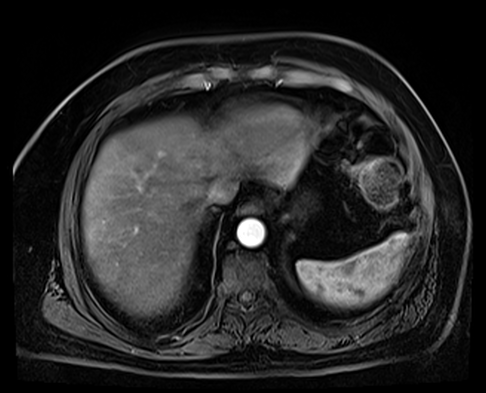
Liver MRI, transverse image.
T1 fat-sat after contrast, arterial phase.
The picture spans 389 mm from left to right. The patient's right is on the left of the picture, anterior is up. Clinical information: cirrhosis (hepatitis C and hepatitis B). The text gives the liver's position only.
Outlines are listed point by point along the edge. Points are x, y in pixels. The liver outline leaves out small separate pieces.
Liver outline: 249,110 273,110 285,114 295,121 295,127 300,132 303,140 303,153 288,181 281,184 276,180 266,177 231,177 224,174 213,174 210,176 202,188 202,212 192,230 193,245 184,261 180,288 174,298 166,306 160,309 141,312 119,302 104,286 93,266 92,246 89,235 89,219 87,217 87,195 92,184 96,168 108,142 118,136 139,130 150,129 173,120 187,120 197,126 206,126 218,120 225,119 233,114.